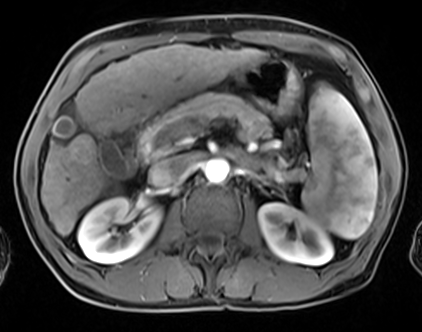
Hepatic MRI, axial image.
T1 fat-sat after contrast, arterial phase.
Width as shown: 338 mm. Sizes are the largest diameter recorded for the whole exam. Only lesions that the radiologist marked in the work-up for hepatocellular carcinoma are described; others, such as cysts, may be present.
Reading: A 29 mm lesion in segment 5 is seen. It is hyperintense in the arterial phase.
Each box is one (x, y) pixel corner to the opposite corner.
Bounding box of the lesion: (69, 135) to (95, 164).
Summary: With all sequences, the radiologist's category is LR-5 (definitely HCC). Biopsy showed well differentiated hepatocellular carcinoma.